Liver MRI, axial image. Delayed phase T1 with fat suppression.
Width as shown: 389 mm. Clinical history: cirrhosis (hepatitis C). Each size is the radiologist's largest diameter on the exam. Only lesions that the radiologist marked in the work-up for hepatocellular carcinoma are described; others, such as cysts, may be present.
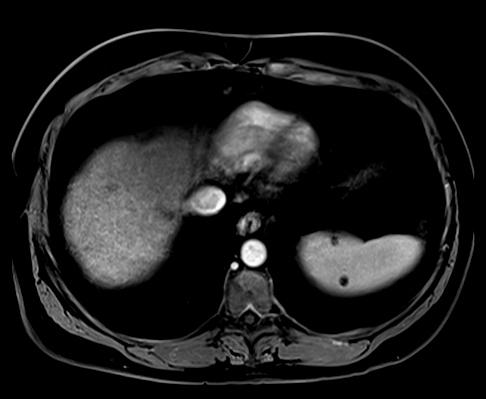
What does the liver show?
This image shows a 14 mm observation in segment 8. It washes out in the delayed phase. It is cut away from its widest part here.
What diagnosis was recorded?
Reading of the full exam: LI-RADS category LR-4 (probably HCC). The radiologist's working diagnosis was a dysplastic nodule.